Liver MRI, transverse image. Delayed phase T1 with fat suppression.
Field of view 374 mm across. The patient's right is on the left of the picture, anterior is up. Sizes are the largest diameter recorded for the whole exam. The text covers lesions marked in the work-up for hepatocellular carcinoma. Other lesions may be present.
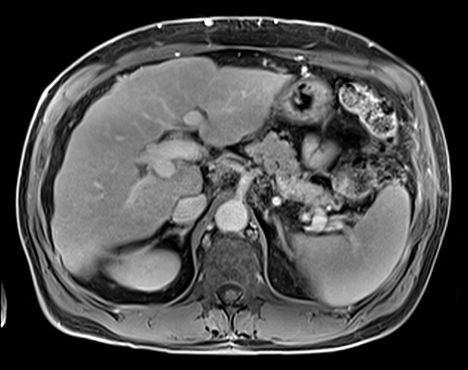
{"findings": "This image shows a 16 mm segment III lesion. It shows no washout in the delayed phase and shows no capsule.",
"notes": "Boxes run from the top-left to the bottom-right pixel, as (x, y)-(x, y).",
"position": "Bounding box of the lesion: (209, 106)-(221, 120).", "impression": "With all sequences, the radiologist's category is LR-4 (probably HCC). Tissue diagnosis: moderately differentiated HCC."}